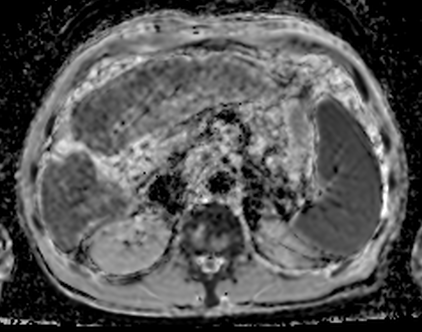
MRI of the liver, axial slice.
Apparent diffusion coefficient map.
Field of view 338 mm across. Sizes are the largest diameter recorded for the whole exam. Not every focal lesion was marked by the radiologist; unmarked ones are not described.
There is a lesion of 29 mm in segment V. It can be seen on the ADC map.
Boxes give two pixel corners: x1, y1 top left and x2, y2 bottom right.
Position of the lesion: x1=66 y1=153 x2=97 y2=185.